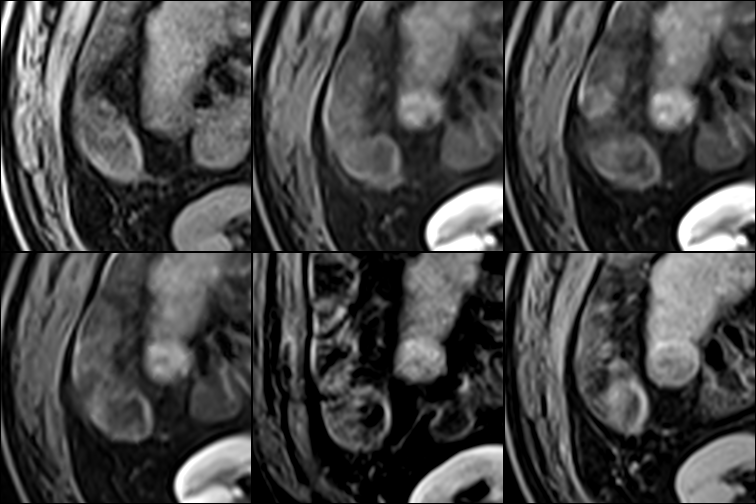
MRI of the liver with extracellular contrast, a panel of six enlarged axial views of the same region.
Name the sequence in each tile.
Top row, left to right: pre-contrast T1; first of three arterial acquisitions; arterial phase, second of three in one breath-hold. Bottom row: arterial phase, third of three in one breath-hold; portal venous phase; delayed phase.
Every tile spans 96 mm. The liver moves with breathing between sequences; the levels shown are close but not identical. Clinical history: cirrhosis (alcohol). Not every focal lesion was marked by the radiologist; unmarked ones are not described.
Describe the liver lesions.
There is a lesion of 23 mm in segment VI. It has low signal on pre-contrast T1. It enhances more than the liver in the arterial phase. It is about isointense to the liver in the portal venous phase. It shows washout in the delayed phase. The radiologist also recorded an enhancing capsule.
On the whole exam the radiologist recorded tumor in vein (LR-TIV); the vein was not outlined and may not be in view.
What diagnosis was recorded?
23 mm segment VI lesion. Recorded as hepatocellular carcinoma.